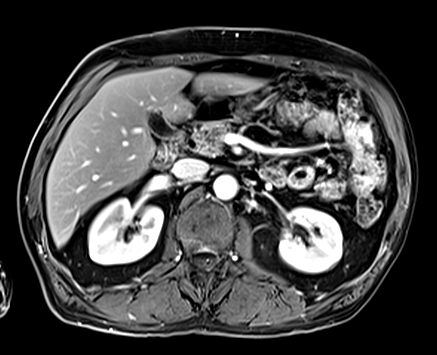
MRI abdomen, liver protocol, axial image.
T1 fat-sat after contrast, portal venous phase.
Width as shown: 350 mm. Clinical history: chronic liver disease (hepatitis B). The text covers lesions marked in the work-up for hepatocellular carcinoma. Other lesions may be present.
IMPRESSION: No hepatocellular carcinoma was diagnosed in this patient.
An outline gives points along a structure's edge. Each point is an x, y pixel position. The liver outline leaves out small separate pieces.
The outline of the liver runs through 167,68 191,74 188,82 178,87 178,92 191,106 193,111 185,117 175,119 167,116 159,107 149,107 147,109 148,130 154,142 154,153 150,158 148,168 137,179 118,190 112,191 99,199 93,205 80,211 62,245 59,246 53,236 53,231 49,221 47,202 49,199 50,175 60,147 69,130 84,110 95,100 96,96 109,83 122,78 137,77 139,75 163,71. A separate part of the liver in this plane: 201,74 240,75 264,81 263,83 243,92 195,93 194,84 198,76.